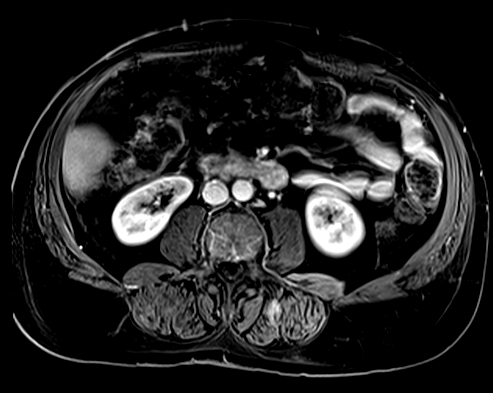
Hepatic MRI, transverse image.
T1 fat-sat after contrast, portal venous phase.
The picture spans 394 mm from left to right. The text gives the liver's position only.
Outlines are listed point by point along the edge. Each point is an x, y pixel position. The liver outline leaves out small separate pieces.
Liver outline: 77,130 94,130 98,132 106,146 106,153 102,161 84,177 84,180 77,187 71,187 66,182 66,155 68,153 68,139.